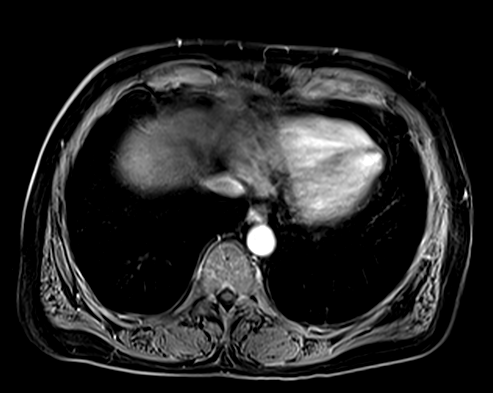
Hepatic MRI, delayed phase T1 with fat suppression, seven axial slices through the liver from superior to inferior.
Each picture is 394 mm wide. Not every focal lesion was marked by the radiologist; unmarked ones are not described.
(1/7)
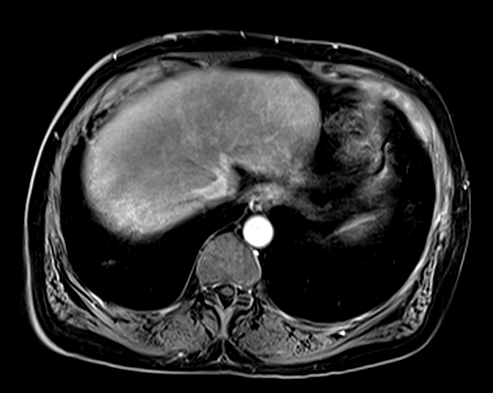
(2/7)
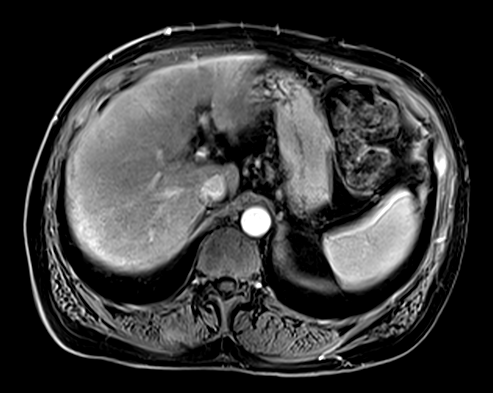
(3/7) A lesion of 35 mm in segment VIII is brighter than the liver in the delayed phase and has no enhancing capsule.
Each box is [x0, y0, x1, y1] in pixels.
Bounding box of the 35 mm lesion in segment VIII: [91, 116, 118, 151].
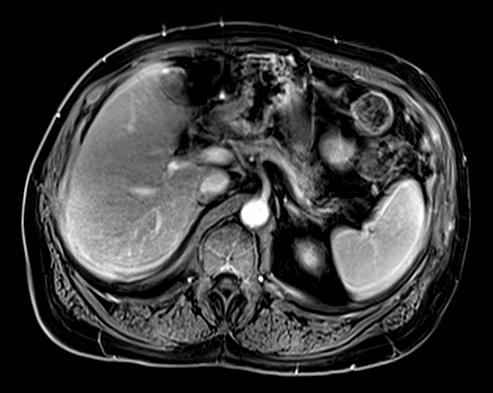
(4/7)
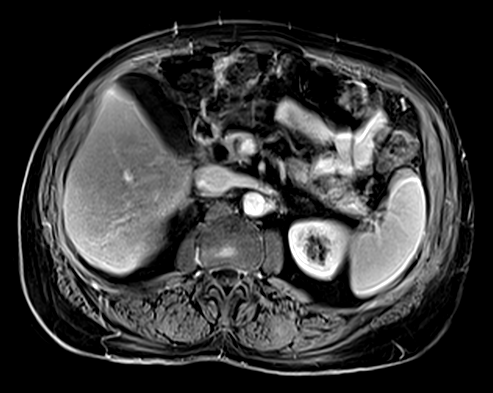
(5/7)
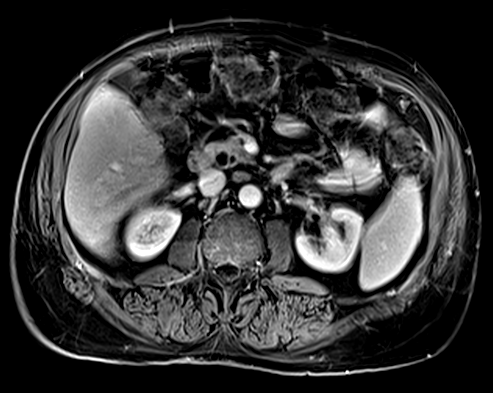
(6/7)
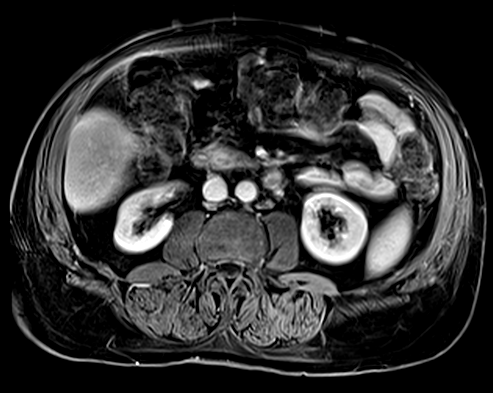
(7/7)
- Findings: The lesion of 9 mm in segment VIII cannot be told from the liver in the delayed phase. The lesion of 9 mm in segment IV cannot be told from the liver in the delayed phase.
- Impression: Three lesions marked on this exam: 9 mm segment VIII lesion, LR-4, presumed dysplastic nodule; 9 mm lesion in segment IV, LR-4, presumed dysplastic nodule; lesion of 35 mm in segment VIII, LR-5, biopsy-proven HCC. Recorded pattern: single tumor; Barcelona criteria: early stage. Known cirrhosis. Background liver as recorded for the exam: moderate cirrhotic distortion.